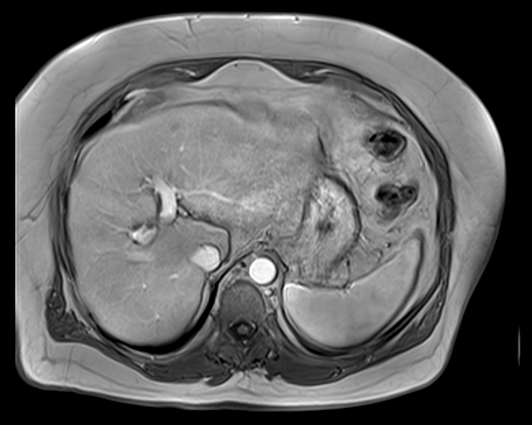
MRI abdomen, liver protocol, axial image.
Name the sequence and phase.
Portal venous phase T1 with incomplete fat suppression.
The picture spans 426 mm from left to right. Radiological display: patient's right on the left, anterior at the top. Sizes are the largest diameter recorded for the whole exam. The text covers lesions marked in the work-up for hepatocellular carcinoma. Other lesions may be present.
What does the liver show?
No HCC was found on this exam. Background: cirrhosis.